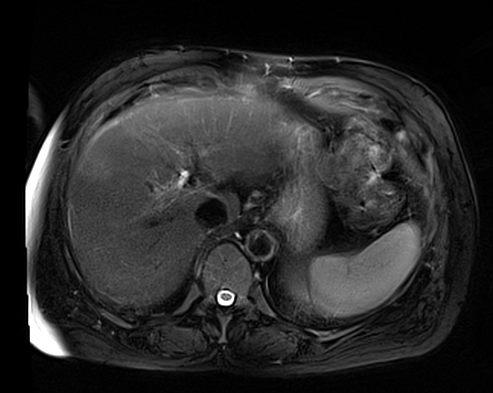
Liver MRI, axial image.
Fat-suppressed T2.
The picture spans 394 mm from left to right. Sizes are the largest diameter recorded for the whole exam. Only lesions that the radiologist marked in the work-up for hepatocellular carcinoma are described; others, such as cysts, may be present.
Description: Observation of 3.5 cm in segment 8. It is slightly brighter than the liver on T2.
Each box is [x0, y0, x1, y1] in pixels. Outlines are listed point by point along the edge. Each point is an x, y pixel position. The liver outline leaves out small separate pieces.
The observation lies within [78, 158, 112, 180].
Conclusion: On the whole exam it was read as LI-RADS category LR-5 (definitely HCC). Biopsy: well differentiated hepatocellular carcinoma.
Liver outline: 192,100 248,100 260,101 273,106 273,123 277,138 277,151 273,168 268,177 263,180 240,180 224,186 222,190 224,193 234,194 238,199 238,213 230,221 227,221 228,210 225,205 216,198 210,198 195,207 194,218 205,230 204,237 198,245 192,248 177,284 163,297 136,302 109,295 96,288 85,277 74,240 71,199 80,167 88,152 115,126 135,112 158,109.